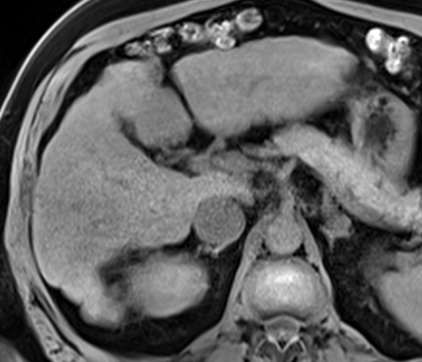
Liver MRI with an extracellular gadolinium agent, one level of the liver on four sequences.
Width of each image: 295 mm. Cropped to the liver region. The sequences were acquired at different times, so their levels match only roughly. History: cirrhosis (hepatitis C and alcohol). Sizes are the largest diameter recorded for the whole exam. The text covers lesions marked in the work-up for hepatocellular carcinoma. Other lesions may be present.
Image 1: Unenhanced T1 fat-sat. The 3.2 cm mass in segment VI is not visible on pre-contrast T1.
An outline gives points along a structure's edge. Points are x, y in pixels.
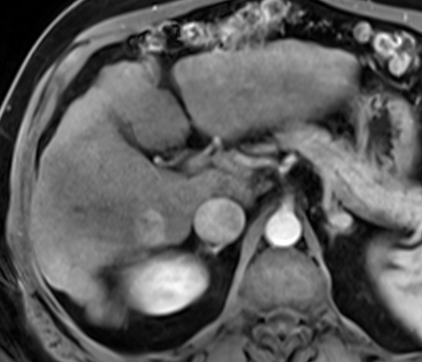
Image 2: T1 fat-sat after contrast, arterial phase. The mass is hyperenhancing in the arterial phase. Outline of the mass: 146,210 152,210 159,214 164,228 163,240 155,245 146,244 137,237 134,231 135,222.
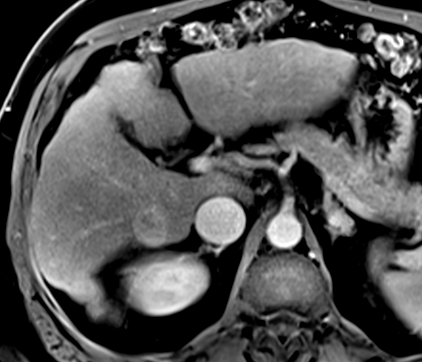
Image 3: Portal venous phase T1 with fat suppression. The mass remains hyperintense to the liver in the portal venous phase without washout and has a non-enhancing capsule. The outline of the mass runs through 150,206 160,206 164,208 168,218 168,233 162,245 158,247 142,245 138,241 132,227 136,214.
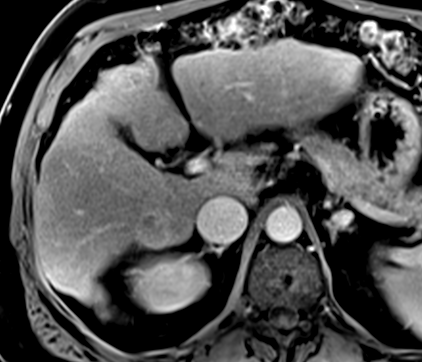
Image 4: Fat-suppressed T1, delayed phase. The mass is about isointense to the liver in the delayed phase and is bordered by an enhancing capsule. The outline of the mass runs through 155,209 161,209 169,215 169,223 167,225 169,237 161,248 151,248 147,246 141,240 136,229 143,214 151,213.
Description: The radiologist also recorded washout in the delayed phase, which is at most subtle on these images.
Conclusion: 3.2 cm mass in segment VI. LR-5, definitely HCC. Diagnosed as hepatocellular carcinoma on imaging.